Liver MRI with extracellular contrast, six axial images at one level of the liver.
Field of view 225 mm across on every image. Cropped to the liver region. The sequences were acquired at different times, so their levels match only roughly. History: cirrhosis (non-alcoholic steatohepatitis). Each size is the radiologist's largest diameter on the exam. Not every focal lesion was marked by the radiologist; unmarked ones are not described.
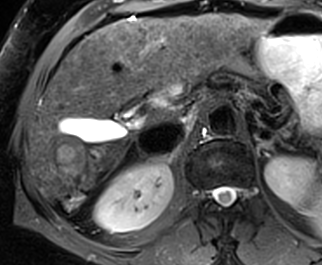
1. Fat-suppressed T2. A 30 mm lesion in segment V is mildly hyperintense on T2.
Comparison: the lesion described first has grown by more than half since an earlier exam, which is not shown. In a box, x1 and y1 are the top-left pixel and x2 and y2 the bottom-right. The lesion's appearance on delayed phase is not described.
Bounding box of the lesion: x1=54 y1=137 x2=84 y2=176.
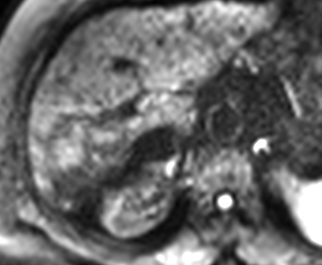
2. DWI at high b-value (b = 800 s/mm²). The lesion is hyperintense on high b-value diffusion. Position of the lesion: x1=55 y1=143 x2=84 y2=172.
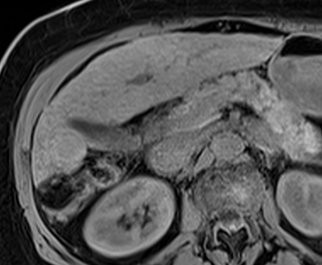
3. Fat-suppressed T1 before contrast. The lesion is about isointense to the liver on pre-contrast T1. Position of the lesion: x1=52 y1=130 x2=85 y2=173.
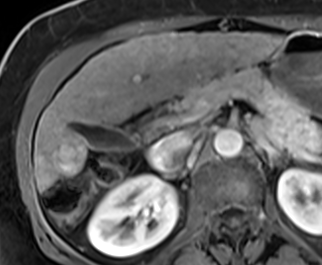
4. Arterial phase T1 with fat suppression. The lesion shows arterial phase hyperenhancement. Bounding box of the lesion: x1=53 y1=140 x2=85 y2=176.
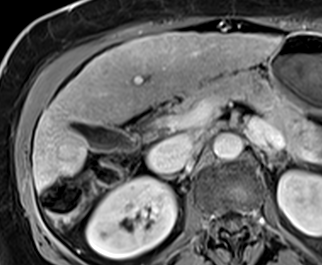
5. Fat-suppressed T1, portal venous phase. The lesion does not wash out in the portal venous phase. Position of the lesion: x1=53 y1=137 x2=86 y2=175.
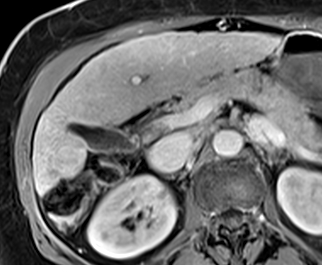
6. T1 fat-sat after contrast, delayed phase.
Major features: arterial phase hyperenhancement, an enhancing capsule and threshold growth. LR-5, definitely HCC. Biopsy showed well differentiated hepatocellular carcinoma.